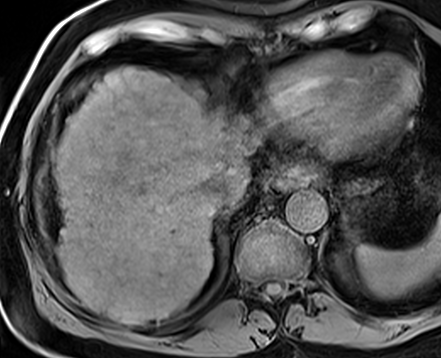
MRI of the liver with extracellular contrast, six matched axial images.
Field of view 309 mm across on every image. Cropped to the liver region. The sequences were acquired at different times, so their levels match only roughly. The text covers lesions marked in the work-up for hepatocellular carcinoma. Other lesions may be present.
1. Unenhanced T1 fat-sat. A 3.1 cm segment IV lesion is about isointense to the liver on pre-contrast T1.
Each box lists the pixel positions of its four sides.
Position of the lesion: left=155, top=128, right=186, bottom=156.
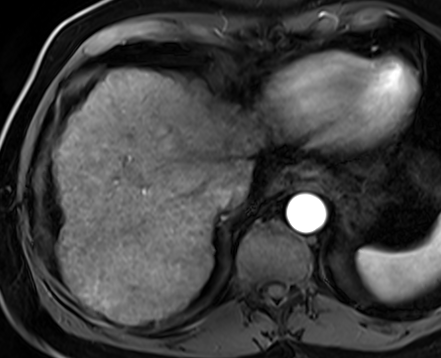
2. Fat-suppressed T1, arterial phase. The lesion has nearly the same signal as the liver in the arterial phase. Bounding box of the lesion: left=155, top=122, right=185, bottom=157.
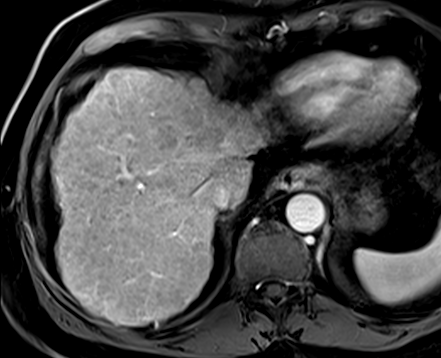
3. Fat-suppressed T1, portal venous phase. The lesion is darker than the liver in the portal venous phase (washout). Position of the lesion: left=152, top=123, right=178, bottom=154.
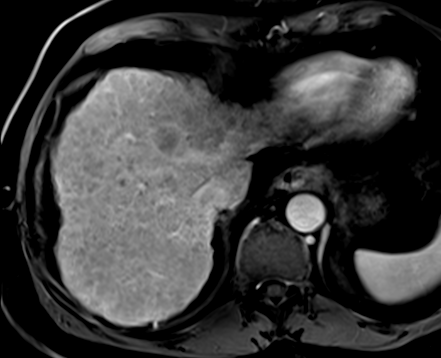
4. T1 fat-sat after contrast, delayed phase. The lesion washes out in the delayed phase. Position of the lesion: left=155, top=128, right=184, bottom=156.
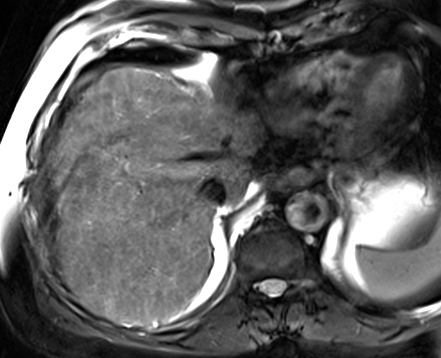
5. T2 with fat suppression. The lesion has no correlate on T2.
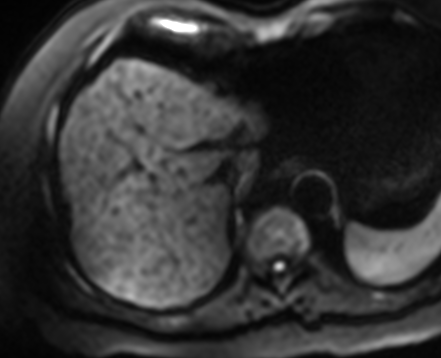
6. DWI at high b-value, b800. The lesion cannot be told from the liver on high b-value diffusion.
An enhancing capsule was recorded for this lesion. Arterial phase hyperenhancement was recorded for this lesion but is not obvious on these images. Also recorded: fat in the lesion. LI-RADS category LR-5 (definitely HCC). Diagnosed as hepatocellular carcinoma on imaging.